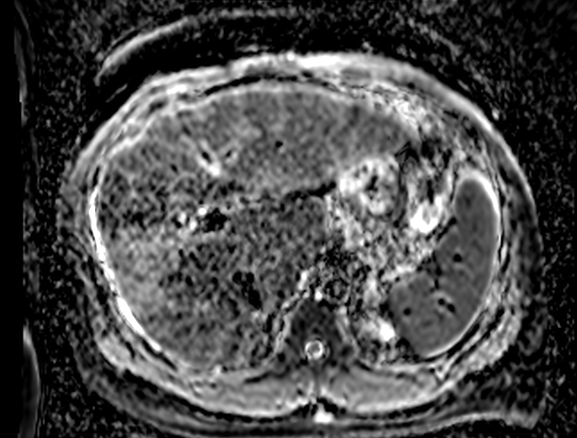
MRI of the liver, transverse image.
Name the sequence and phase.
Apparent diffusion coefficient map.
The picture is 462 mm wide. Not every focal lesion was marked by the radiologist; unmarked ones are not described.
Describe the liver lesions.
No HCC was found on this exam. Background: cirrhosis.